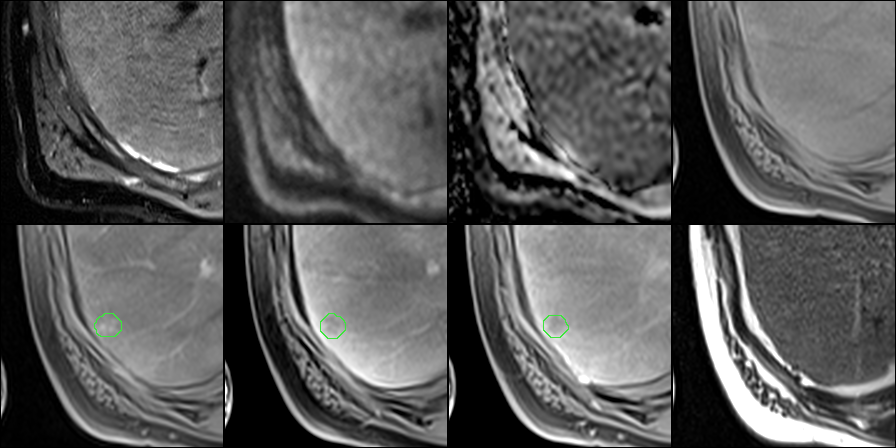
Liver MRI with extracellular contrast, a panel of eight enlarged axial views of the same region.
Tiles from left to right. Upper row: fat-suppressed T2; high-b DWI; ADC map; pre-contrast T1. Lower row: arterial phase; portal venous phase; delayed phase; T2 HASTE.
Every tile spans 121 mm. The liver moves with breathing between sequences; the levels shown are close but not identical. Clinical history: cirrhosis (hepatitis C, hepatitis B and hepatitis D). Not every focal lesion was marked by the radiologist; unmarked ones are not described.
Findings: A 13 mm lesion in segment 7 is seen. It is hyperenhancing in the arterial phase. It is about isointense to the liver in the portal venous phase and is bordered by an enhancing capsule. It is darker than the liver in the delayed phase (washout). It cannot be told from the liver on T2, on high b-value diffusion, on the ADC map or on pre-contrast T1. No restricted diffusion is seen.
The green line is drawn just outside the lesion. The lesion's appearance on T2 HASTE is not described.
IMPRESSION: 13 mm lesion in segment 7. Major features: arterial phase hyperenhancement, washout and an enhancing capsule. LI-RADS LR-5. HCC by imaging criteria.